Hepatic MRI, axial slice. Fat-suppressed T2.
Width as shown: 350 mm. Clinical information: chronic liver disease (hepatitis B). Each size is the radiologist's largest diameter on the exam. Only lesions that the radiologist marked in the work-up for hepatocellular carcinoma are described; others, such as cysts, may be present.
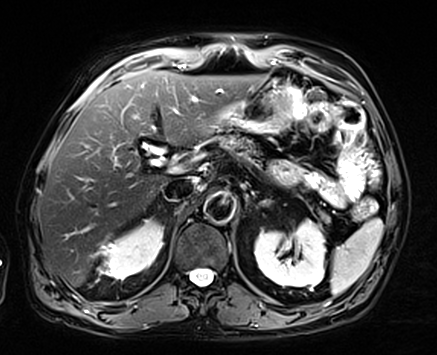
Impression: This patient had no HCC.
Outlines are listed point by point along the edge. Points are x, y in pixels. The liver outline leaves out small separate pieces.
The liver's border passes through (153, 71) (171, 72) (173, 74) (186, 75) (188, 77) (263, 77) (263, 79) (253, 90) (237, 97) (230, 103) (217, 108) (211, 116) (211, 129) (200, 134) (190, 143) (176, 143) (168, 137) (165, 131) (164, 117) (158, 105) (154, 105) (147, 110) (149, 130) (139, 130) (134, 133) (135, 150) (140, 158) (141, 173) (144, 176) (158, 176) (165, 180) (153, 196) (133, 216) (117, 228) (109, 231) (95, 244) (89, 254) (91, 259) (91, 268) (83, 282) (79, 286) (74, 286) (66, 278) (52, 258) (46, 242) (45, 230) (42, 225) (42, 208) (48, 197) (54, 162) (71, 130) (98, 97) (112, 86) (124, 80).